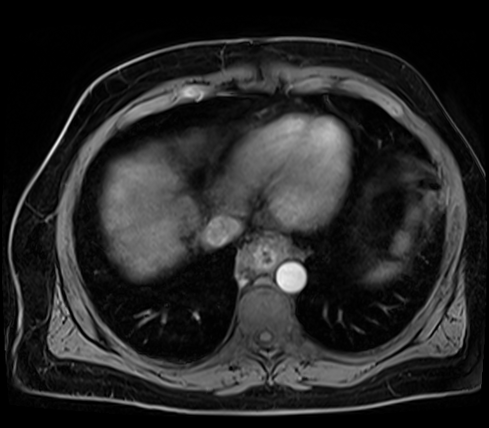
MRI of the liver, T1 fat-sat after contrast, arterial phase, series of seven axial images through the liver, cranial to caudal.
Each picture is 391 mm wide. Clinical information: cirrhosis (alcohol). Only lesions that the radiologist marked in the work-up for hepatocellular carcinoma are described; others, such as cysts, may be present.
(1/7)
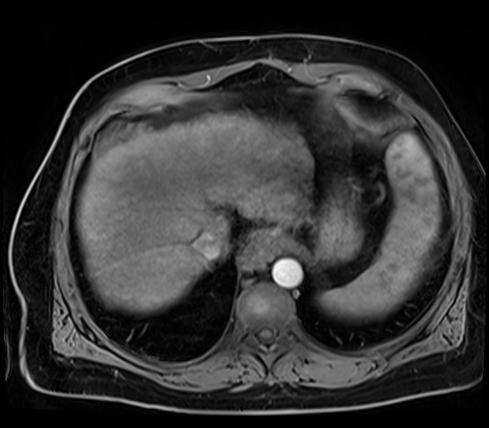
(2/7)
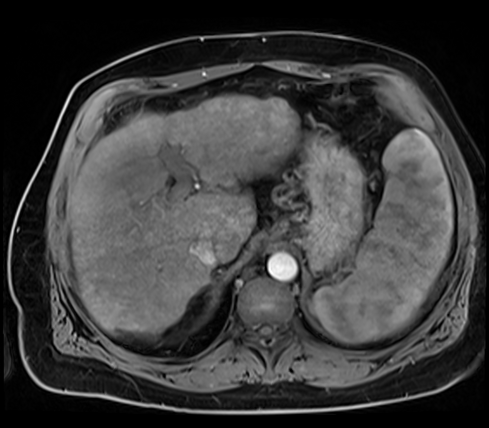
(3/7)
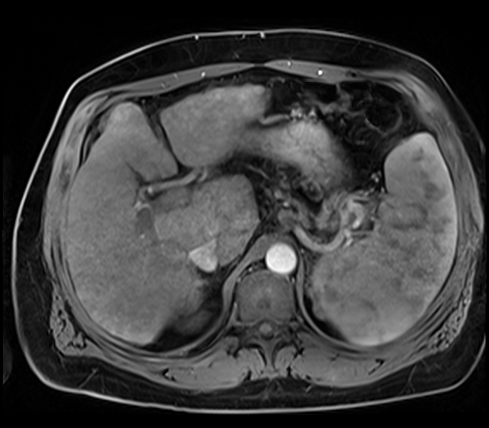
(4/7)
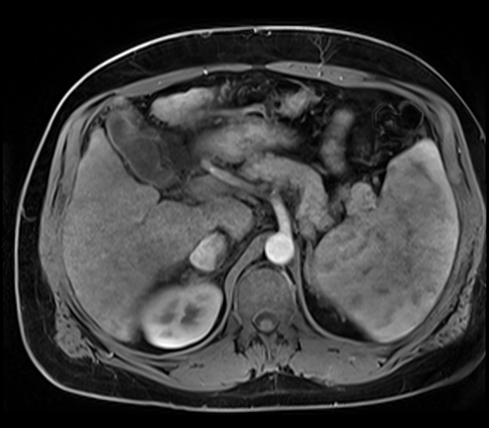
(5/7)
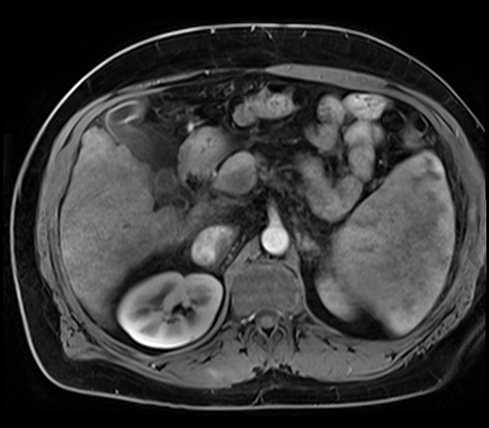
(6/7)
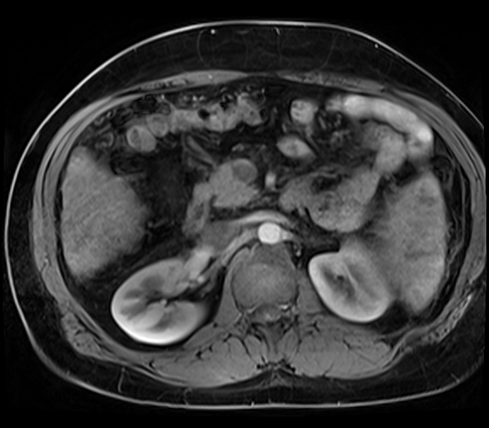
(7/7)
Summary: This patient had no HCC.